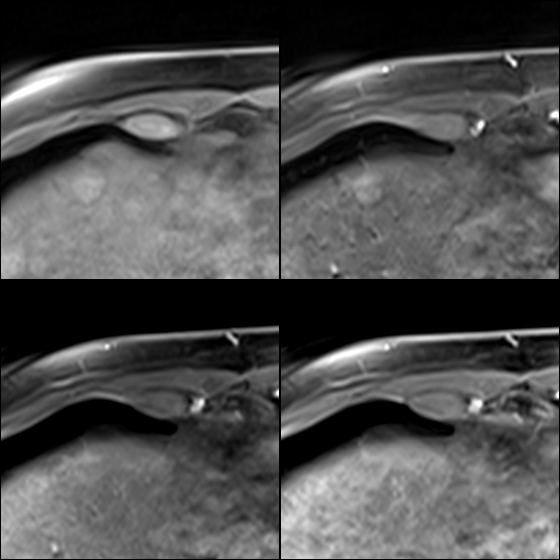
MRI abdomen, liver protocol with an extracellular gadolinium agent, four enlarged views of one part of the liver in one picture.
Tiles from left to right. Upper row: pre-contrast T1; arterial phase. Lower row: portal venous phase; delayed phase.
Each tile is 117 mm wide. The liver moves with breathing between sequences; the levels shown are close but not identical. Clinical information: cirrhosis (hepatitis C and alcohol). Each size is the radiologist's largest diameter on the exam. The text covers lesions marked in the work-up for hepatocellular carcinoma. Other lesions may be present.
- Findings: This image shows a lesion of 12 mm in segment 4. It has high signal on pre-contrast T1. It is brighter than the liver in the arterial phase. It is not visible in the portal venous phase or in the delayed phase.
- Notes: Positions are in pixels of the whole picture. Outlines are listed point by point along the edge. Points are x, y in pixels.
- Position: On the arterial phase tile, the outline of the lesion in segment 4 runs through 362,186 376,186 379,189 379,198 365,204 358,196.
- Impression: 12 mm segment 4 lesion. Major features: arterial phase hyperenhancement. LI-RADS category LR-3 (intermediate probability of malignancy). The radiologist's working diagnosis was a dysplastic nodule. A further 16 mm lesion in segment 8 is also in view (LR-5, HCC by imaging).